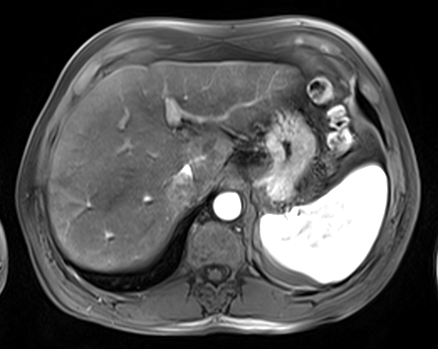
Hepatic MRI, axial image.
Arterial phase T1 with fat suppression.
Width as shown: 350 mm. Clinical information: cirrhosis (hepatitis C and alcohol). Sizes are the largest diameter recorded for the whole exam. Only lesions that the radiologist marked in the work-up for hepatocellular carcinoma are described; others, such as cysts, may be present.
Findings: A lesion of 32 mm in segment VII is seen. It shows arterial phase hyperenhancement.
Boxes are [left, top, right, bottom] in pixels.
Position of the lesion: [166, 173, 195, 209].
Summary: On the whole exam it was read as LI-RADS category LR-5 (definitely HCC). Biopsy showed moderately differentiated hepatocellular carcinoma.